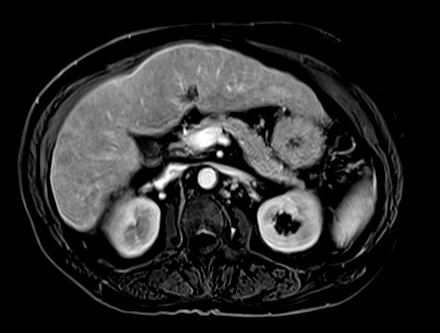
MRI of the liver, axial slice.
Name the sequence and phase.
Fat-suppressed T1, portal venous phase.
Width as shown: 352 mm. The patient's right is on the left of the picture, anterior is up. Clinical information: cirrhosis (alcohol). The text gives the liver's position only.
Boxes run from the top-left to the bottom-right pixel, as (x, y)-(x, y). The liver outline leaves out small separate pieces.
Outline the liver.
Bounding box of the liver: (56, 48)-(324, 224).